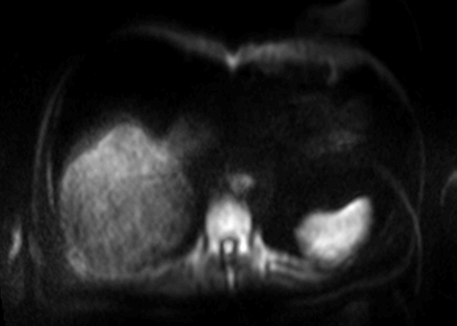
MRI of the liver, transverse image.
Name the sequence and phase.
Diffusion-weighted, high b-value (b = 600).
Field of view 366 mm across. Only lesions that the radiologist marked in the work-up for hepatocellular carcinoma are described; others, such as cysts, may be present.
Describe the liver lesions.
No HCC was found on this exam. Background: cirrhosis.